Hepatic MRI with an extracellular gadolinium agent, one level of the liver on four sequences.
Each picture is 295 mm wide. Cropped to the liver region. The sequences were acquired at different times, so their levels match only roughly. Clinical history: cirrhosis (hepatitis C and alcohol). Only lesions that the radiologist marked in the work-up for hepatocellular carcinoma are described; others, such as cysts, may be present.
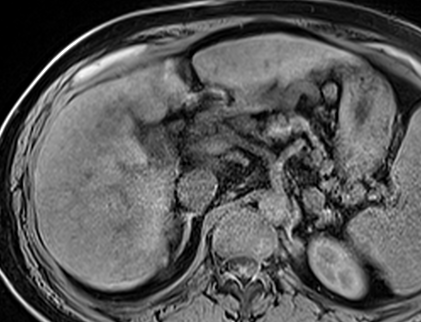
(1/4) Fat-suppressed T1 before contrast. The 6 mm segment 6 lesion is not visible on pre-contrast T1.
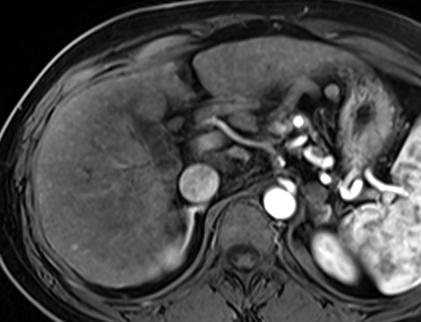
(2/4) T1 fat-sat after contrast, arterial phase. The lesion enhances more than the liver in the arterial phase.
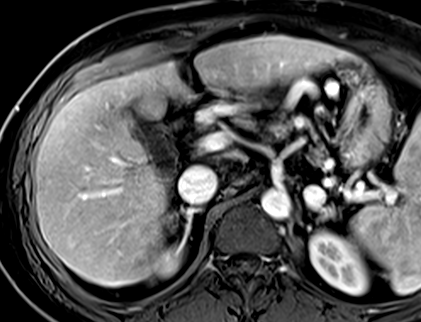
(3/4) Portal venous phase T1 with fat suppression. The lesion stays brighter than the liver in the portal venous phase (no washout) and shows no capsule.
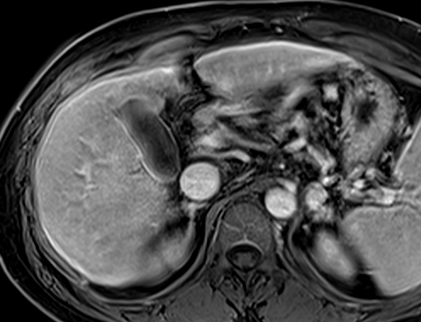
(4/4) Delayed phase T1 with fat suppression. The lesion cannot be told from the liver in the delayed phase.
{"impression": "Lesion of 6 mm in segment 6. Major LI-RADS features recorded: arterial phase hyperenhancement. LR-4, probably HCC. The major features alone give LR-3; ancillary features allow a step up to LR-4. Recorded as a presumed dysplastic nodule; not diagnosed as HCC."}